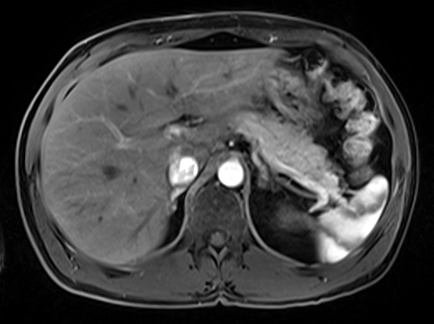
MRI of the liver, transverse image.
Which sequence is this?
T1 fat-sat after contrast, arterial phase.
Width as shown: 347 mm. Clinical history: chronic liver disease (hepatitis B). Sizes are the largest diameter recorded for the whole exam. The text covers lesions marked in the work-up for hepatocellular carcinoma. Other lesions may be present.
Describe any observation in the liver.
No HCC was found on this exam.
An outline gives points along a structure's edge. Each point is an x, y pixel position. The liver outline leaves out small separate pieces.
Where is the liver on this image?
Liver outline: (158, 51) (186, 51) (202, 55) (224, 54) (236, 51) (281, 51) (272, 60) (269, 68) (264, 74) (234, 107) (212, 113) (184, 111) (160, 125) (159, 127) (164, 129) (170, 126) (193, 128) (208, 124) (225, 123) (212, 139) (211, 144) (200, 164) (198, 159) (189, 153) (173, 155) (167, 159) (163, 170) (165, 183) (169, 188) (165, 198) (165, 211) (162, 220) (162, 227) (156, 241) (147, 250) (135, 257) (122, 261) (111, 261) (81, 248) (74, 242) (57, 220) (51, 207) (46, 189) (46, 176) (44, 173) (46, 149) (59, 115) (74, 93) (90, 78) (108, 66) (125, 59).